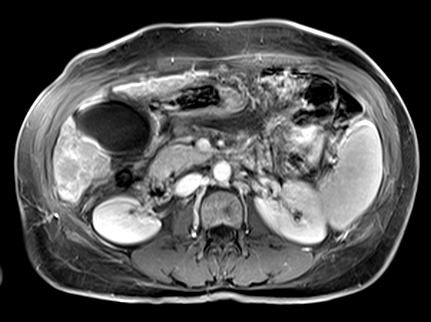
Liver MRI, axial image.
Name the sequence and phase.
Delayed phase T1 with fat suppression.
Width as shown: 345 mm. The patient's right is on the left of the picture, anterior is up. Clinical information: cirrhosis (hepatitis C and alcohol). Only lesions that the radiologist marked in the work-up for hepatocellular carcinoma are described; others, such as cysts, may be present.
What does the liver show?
This image shows a 21 mm segment 6 lesion. It washes out in the delayed phase. Lesion of 18 mm in segment 6. It shows subtle washout in the delayed phase.
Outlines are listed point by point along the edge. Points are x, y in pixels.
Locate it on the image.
The outline of the 21 mm lesion in segment 6 runs through 64,159 73,159 78,162 79,172 78,179 76,181 68,181 61,176 59,163. Outline of the 18 mm lesion in segment 6: 84,139 92,139 98,147 96,154 92,158 86,158 79,154 79,144.
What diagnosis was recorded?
Whole exam. The 21 mm lesion in segment 6: LR-5, HCC by imaging. The 18 mm lesion in segment 6: LR-5, HCC by imaging.